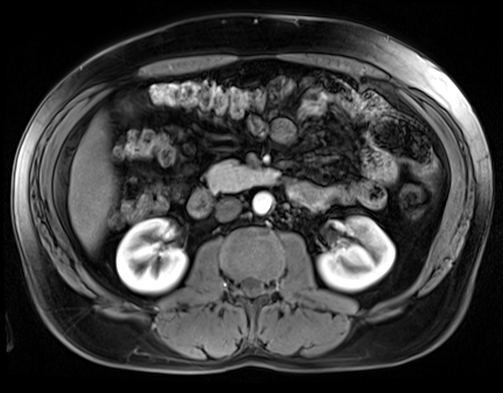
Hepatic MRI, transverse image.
T1 fat-sat after contrast, arterial phase.
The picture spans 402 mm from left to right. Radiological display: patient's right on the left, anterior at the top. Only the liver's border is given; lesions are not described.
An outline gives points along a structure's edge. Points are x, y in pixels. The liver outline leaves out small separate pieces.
The liver's border passes through 101,117 104,118 105,130 108,136 106,141 108,144 109,168 113,182 113,197 110,207 105,214 105,219 108,224 95,249 90,249 84,244 73,218 71,206 71,181 77,154 92,129 93,124.